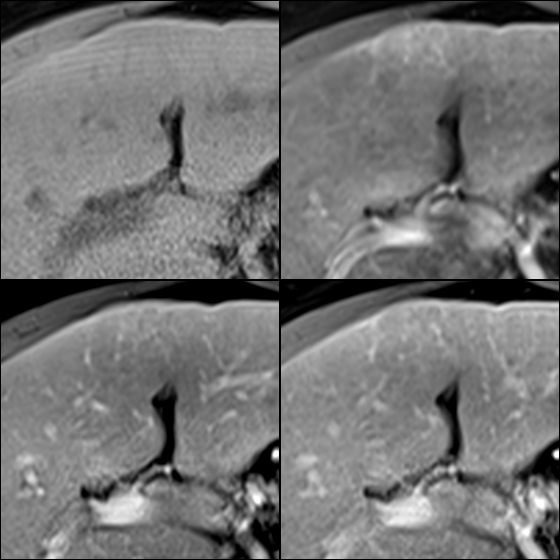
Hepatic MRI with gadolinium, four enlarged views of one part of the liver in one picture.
Top row, left to right: pre-contrast T1; arterial phase. Bottom row: portal venous phase; delayed phase.
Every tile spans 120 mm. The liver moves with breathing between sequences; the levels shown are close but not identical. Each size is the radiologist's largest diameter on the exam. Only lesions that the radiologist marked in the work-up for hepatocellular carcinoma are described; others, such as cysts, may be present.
No HCC was found on this exam. The liver is cirrhotic.